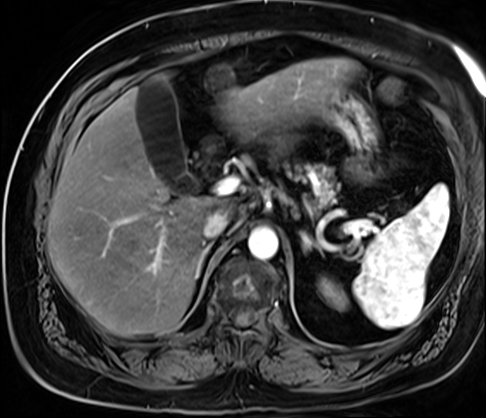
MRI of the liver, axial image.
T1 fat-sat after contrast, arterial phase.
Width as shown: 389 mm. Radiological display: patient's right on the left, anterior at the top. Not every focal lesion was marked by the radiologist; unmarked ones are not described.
IMPRESSION: No HCC was found on this exam. No cirrhosis was recorded.
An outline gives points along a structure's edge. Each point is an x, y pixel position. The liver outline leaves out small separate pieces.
The liver's border passes through 135,88 132,98 136,133 147,164 168,193 167,199 161,204 161,206 164,207 170,205 180,199 193,199 200,201 233,199 235,200 235,203 232,214 220,209 208,215 202,222 200,241 196,246 191,263 188,299 186,306 180,315 174,321 163,327 115,328 104,322 98,315 87,307 78,298 73,288 60,274 51,247 51,223 65,176 73,155 80,143 91,127 121,98. Another part of it: 325,59 353,59 358,60 363,64 361,70 354,75 344,88 335,92 320,109 311,115 304,117 290,127 274,127 258,135 245,139 238,139 232,136 219,124 217,113 219,98 223,93 236,88 242,91 246,90 266,78 285,71 293,65.